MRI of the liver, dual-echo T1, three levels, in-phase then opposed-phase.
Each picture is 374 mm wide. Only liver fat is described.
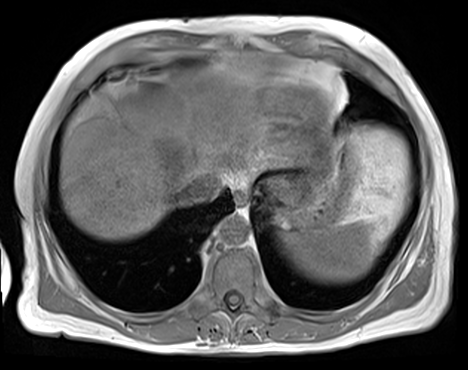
(1/6) T1 in-phase.
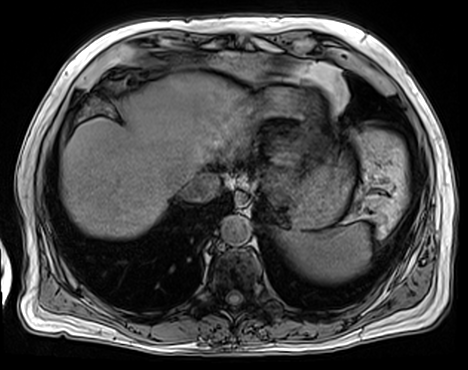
(2/6) T1 out-of-phase.
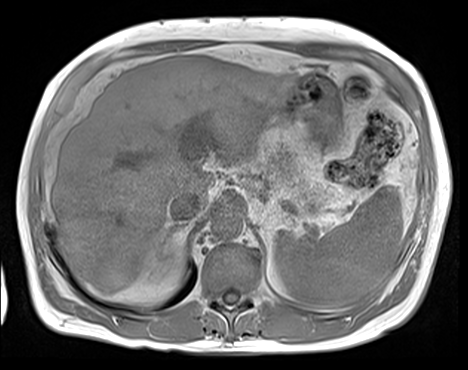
(3/6) T1 in-phase.
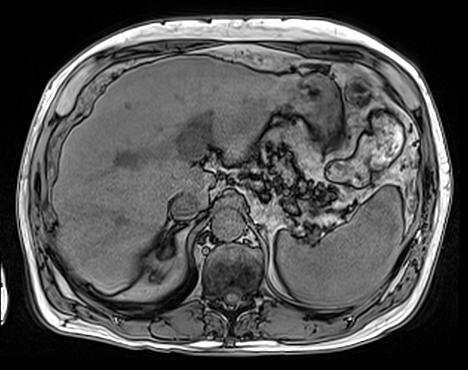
(4/6) Opposed-phase T1.
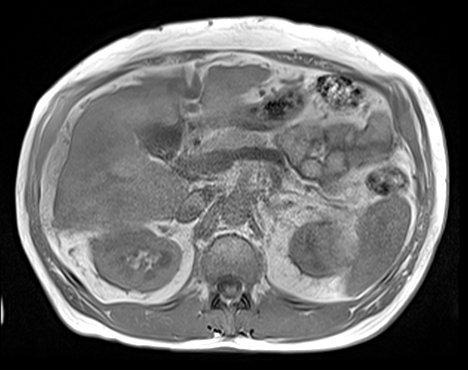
(5/6) In-phase T1.
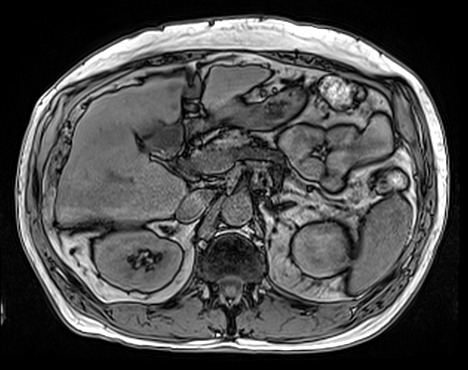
(6/6) T1 out-of-phase.
Description: There is no clear signal loss from in-phase to opposed-phase.
IMPRESSION: No steatosis.